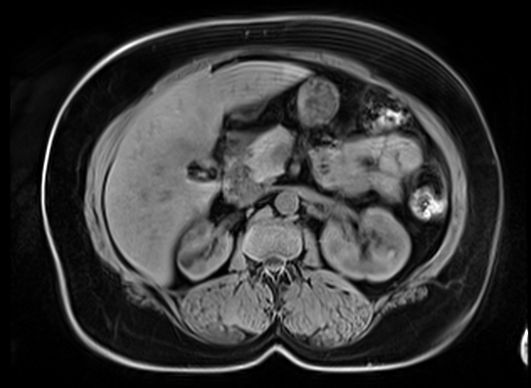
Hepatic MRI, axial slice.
Unenhanced T1 fat-sat.
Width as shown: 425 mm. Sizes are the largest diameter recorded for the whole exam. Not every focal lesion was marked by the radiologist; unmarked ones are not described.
A 30 mm lesion in segment VII is seen. It is hypointense on pre-contrast T1. It is cut away from its widest part here.
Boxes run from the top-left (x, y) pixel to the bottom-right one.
The lesion lies within (188, 203) to (207, 221).